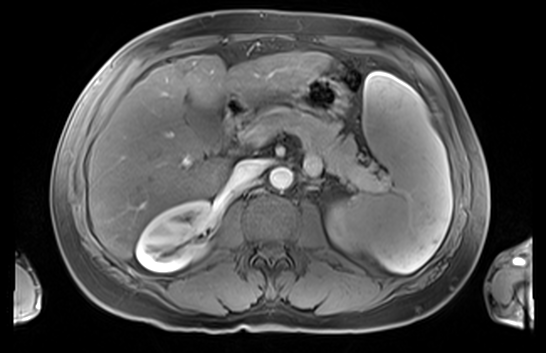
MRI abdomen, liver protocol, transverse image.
T1 fat-sat after contrast, arterial phase.
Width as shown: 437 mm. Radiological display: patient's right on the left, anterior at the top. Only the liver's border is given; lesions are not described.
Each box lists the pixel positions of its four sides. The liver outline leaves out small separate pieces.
The liver lies within left=89, top=51, right=333, bottom=258.